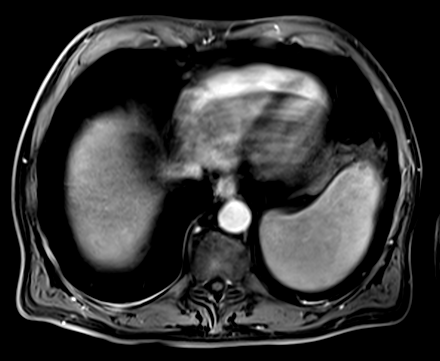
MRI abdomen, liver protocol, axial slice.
Fat-suppressed T1, portal venous phase.
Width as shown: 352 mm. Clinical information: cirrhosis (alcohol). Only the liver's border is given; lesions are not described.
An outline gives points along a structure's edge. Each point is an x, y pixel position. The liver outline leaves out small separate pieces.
The outline of the liver runs through (104, 118) (110, 118) (120, 127) (132, 154) (132, 168) (128, 179) (116, 190) (111, 190) (102, 184) (92, 174) (86, 162) (86, 145) (90, 133) (96, 127) (98, 122).